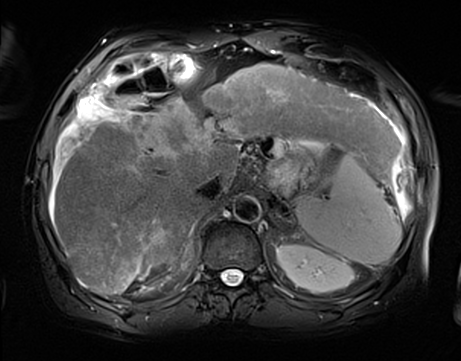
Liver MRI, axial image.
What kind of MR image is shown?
T2 with fat suppression.
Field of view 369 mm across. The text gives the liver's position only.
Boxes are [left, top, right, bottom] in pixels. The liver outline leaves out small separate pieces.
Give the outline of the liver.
Bounding box of the liver: [56, 65, 399, 290].